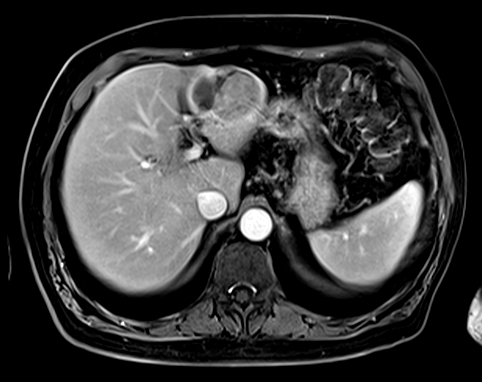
Liver MRI, axial slice.
Portal venous phase T1 with fat suppression.
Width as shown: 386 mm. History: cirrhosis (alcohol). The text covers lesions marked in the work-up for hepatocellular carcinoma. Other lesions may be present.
Findings: This image shows a 6.2 cm mass in segments 2 and 3. It is darker than the liver in the portal venous phase (washout). An enhancing capsule in the portal venous phase was recorded for this lesion.
Summary: Reading of the full exam: LR-5 (definitely HCC). HCC by imaging criteria.